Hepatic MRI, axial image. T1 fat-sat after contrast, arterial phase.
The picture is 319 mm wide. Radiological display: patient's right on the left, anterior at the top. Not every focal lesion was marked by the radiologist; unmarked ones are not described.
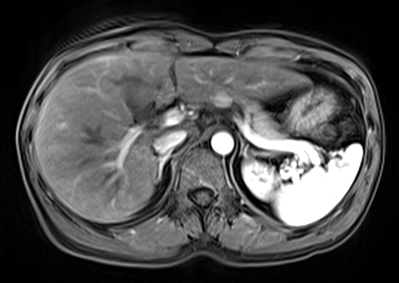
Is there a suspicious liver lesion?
There is an 18 mm lesion in segment III. It shows arterial phase hyperenhancement.
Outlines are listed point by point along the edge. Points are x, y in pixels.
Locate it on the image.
Outline of the lesion: 218,92 224,92 229,96 232,101 229,107 217,106 214,103 215,95.
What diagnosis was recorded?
With all sequences, the radiologist's category is LI-RADS category LR-5 (definitely HCC). Biopsy: moderately differentiated hepatocellular carcinoma.